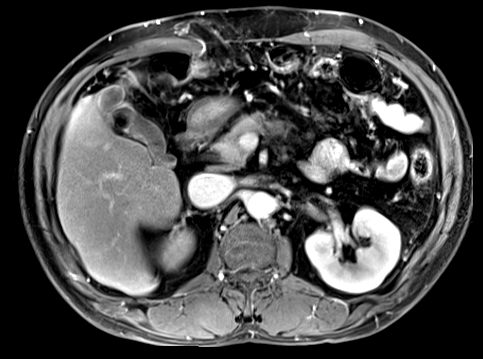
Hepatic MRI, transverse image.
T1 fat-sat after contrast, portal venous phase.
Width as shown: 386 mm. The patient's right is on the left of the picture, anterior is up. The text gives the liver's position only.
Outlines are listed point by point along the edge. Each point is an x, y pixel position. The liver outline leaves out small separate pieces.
The outline of the liver runs through 89,98 92,98 94,103 98,106 105,126 110,133 115,138 123,139 138,147 144,154 149,166 154,169 167,170 174,183 175,212 173,216 162,224 152,225 146,221 140,220 135,226 135,242 139,264 149,283 147,287 141,291 120,286 100,278 92,271 86,262 77,240 70,233 66,225 61,207 60,176 68,141 68,130 83,102.